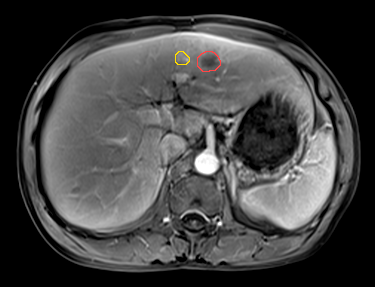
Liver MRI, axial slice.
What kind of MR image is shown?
T1 fat-sat after contrast, delayed phase.
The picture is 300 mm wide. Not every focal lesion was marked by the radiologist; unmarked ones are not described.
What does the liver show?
There is a 12 mm segment 2 lesion. It is about isointense to the liver in the delayed phase and has no enhancing capsule. The radiologist also recorded washout in the delayed phase, which is at most subtle on this image. An 18 mm lesion in segment 2 is seen. It is darker than the liver in the delayed phase (washout). This slice passes off its center. The radiologist also recorded an enhancing capsule in the delayed phase.
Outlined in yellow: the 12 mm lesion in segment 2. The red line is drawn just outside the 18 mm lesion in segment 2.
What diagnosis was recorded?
Whole exam. The 12 mm lesion in segment 2: LR-5, HCC by imaging. The 18 mm lesion in segment 2: LR-5, HCC by imaging.